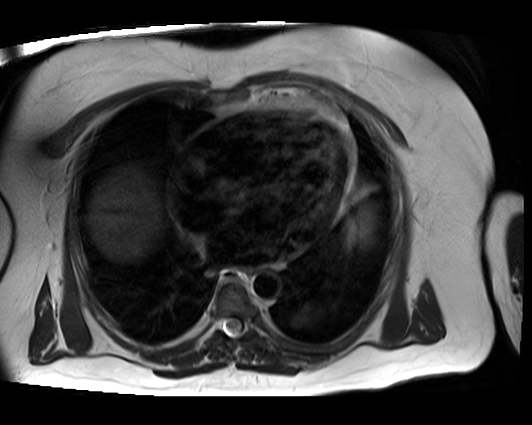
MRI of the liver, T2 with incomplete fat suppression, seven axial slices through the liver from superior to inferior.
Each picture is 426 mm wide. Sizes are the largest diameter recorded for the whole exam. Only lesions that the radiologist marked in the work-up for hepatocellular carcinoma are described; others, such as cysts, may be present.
(1/7)
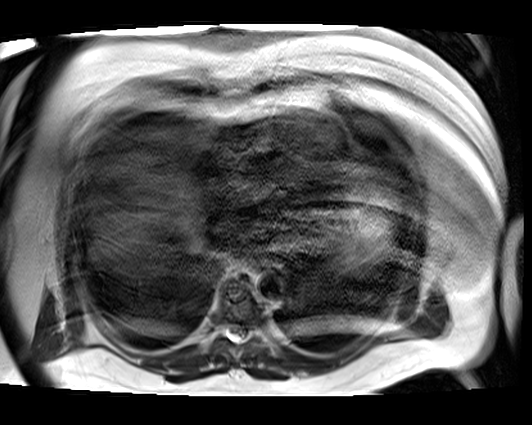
(2/7)
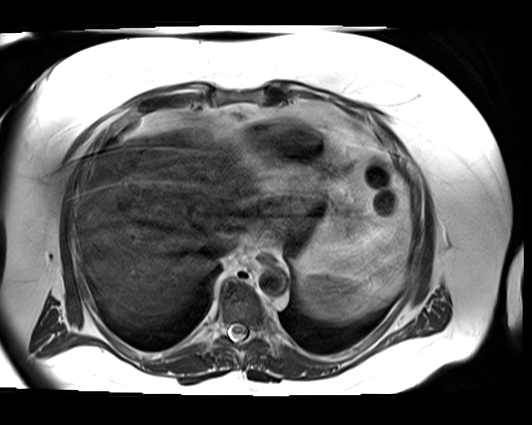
(3/7)
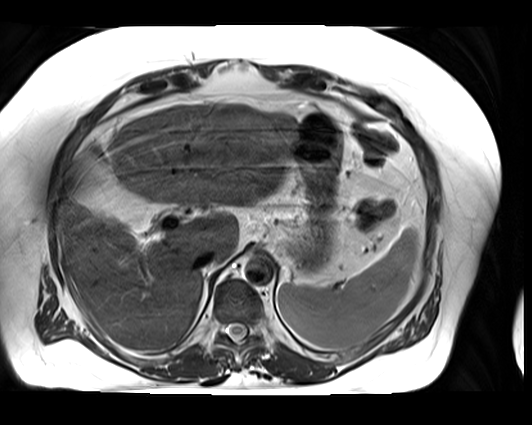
(4/7)
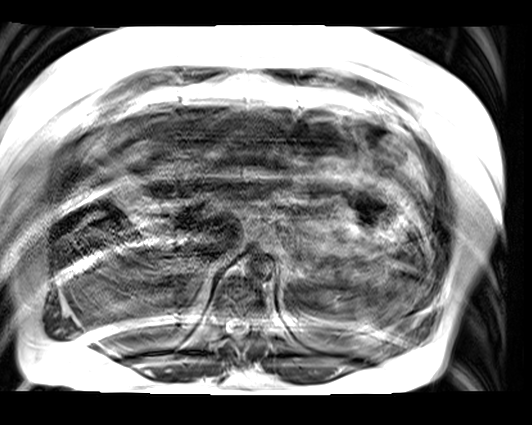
(5/7)
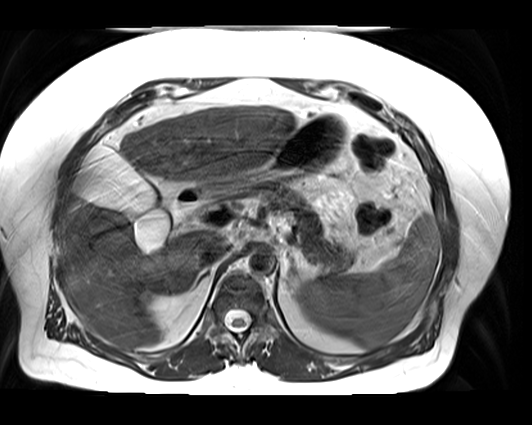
(6/7)
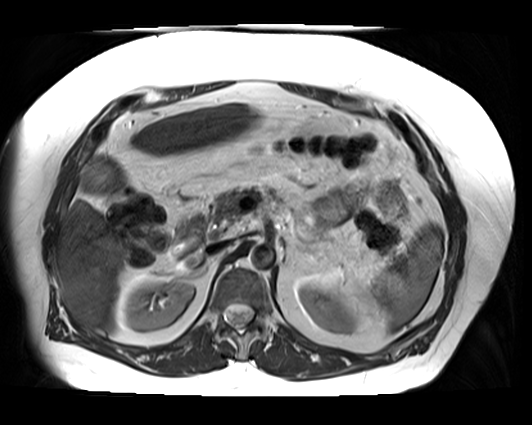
(7/7)
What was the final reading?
No hepatocellular carcinoma was diagnosed in this patient. Known cirrhosis.